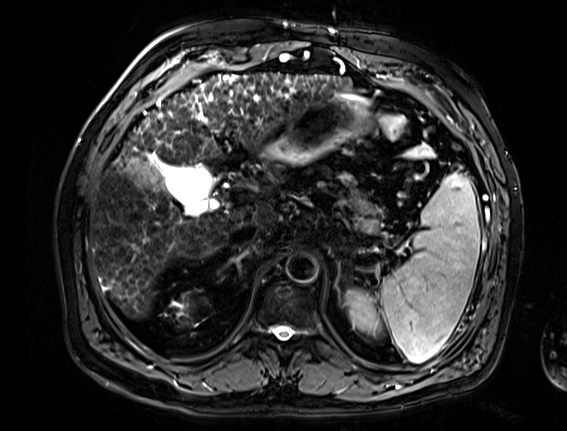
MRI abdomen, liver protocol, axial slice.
T2 with fat suppression.
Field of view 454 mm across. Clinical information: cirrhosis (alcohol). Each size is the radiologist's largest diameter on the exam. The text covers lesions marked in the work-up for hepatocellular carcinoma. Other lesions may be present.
Description: 48 mm lesion in segment V. It is brighter than the liver on T2.
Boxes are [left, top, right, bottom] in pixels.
Bounding box of the lesion: [124, 158, 165, 193].
Conclusion: With all sequences, the radiologist's category is LR-5 (definitely HCC). Biopsy showed well differentiated hepatocellular carcinoma.